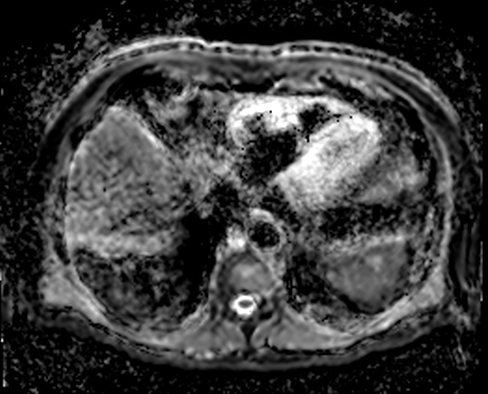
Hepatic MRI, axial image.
ADC map.
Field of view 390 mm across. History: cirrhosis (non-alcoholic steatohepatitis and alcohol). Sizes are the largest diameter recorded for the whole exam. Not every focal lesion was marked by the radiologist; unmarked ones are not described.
IMPRESSION: No HCC was found on this exam.